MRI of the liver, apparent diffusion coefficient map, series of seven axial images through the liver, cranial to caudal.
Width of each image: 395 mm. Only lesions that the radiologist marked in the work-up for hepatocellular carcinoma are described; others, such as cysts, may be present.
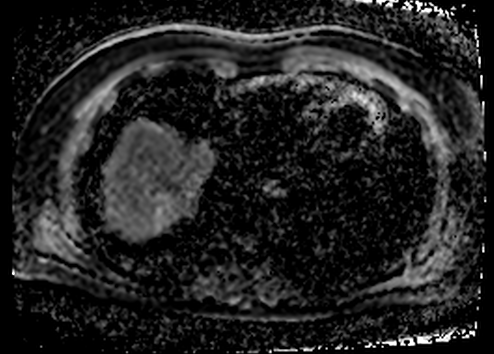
Image 1
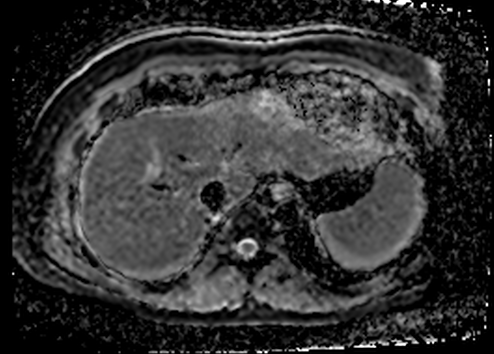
Image 2: A 37 mm segment II lesion can be seen on the ADC map.
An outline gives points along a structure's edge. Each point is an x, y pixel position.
The outline of the lesion in segment II runs through (302, 142) (309, 142) (317, 146) (327, 155) (328, 166) (325, 171) (317, 175) (302, 175) (294, 171) (288, 165) (285, 154) (290, 152).
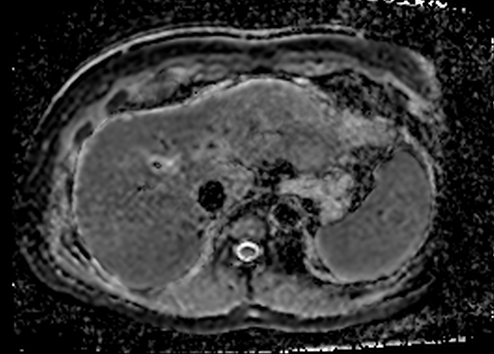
Image 3: The lesion in segment II is seen again. The outline of the lesion in segment II runs through (302, 140) (315, 140) (323, 145) (325, 149) (325, 161) (319, 167) (300, 167) (294, 163) (292, 159) (292, 149) (298, 142).
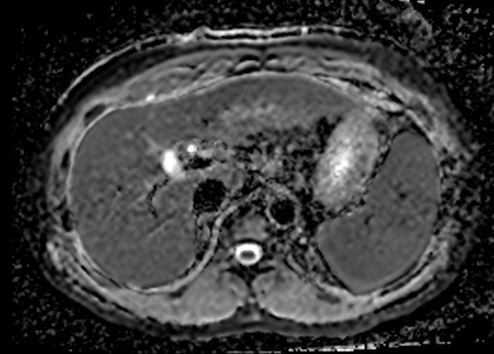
Image 4
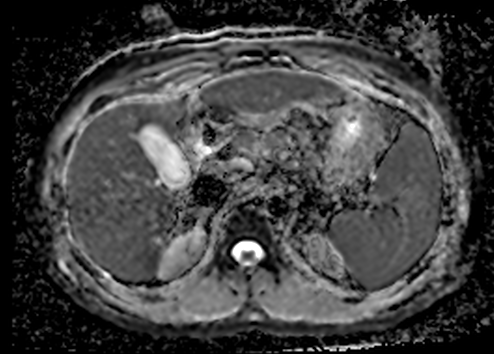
Image 5
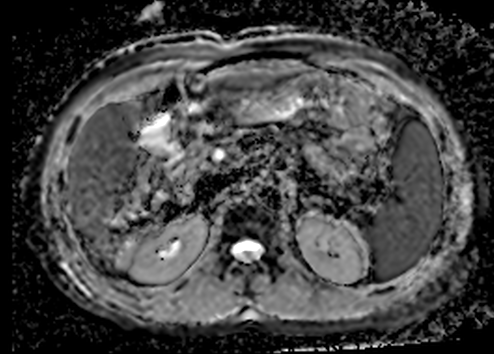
Image 6: A lesion of 12 mm in segment V is visible on the ADC map. Outline of the lesion in segment V: (110, 105) (113, 105) (116, 108) (118, 112) (117, 115) (113, 115) (109, 111).
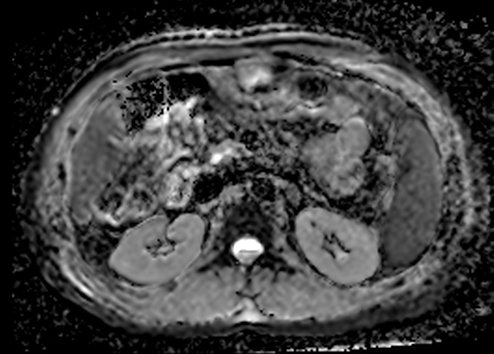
Image 7
- Findings: The 12 mm lesion in segment IV is not visible on the ADC map. The lesion of 9 mm in segment VIII has no correlate on the ADC map. The 6 mm lesion in segment VI has no correlate on the ADC map.
- Impression: Five lesions marked on this exam: 12 mm lesion in segment IV, LR-4, presumed dysplastic nodule; 9 mm segment VIII lesion, LR-4, presumed dysplastic nodule; lesion of 37 mm in segment II, LR-5, HCC by imaging; 12 mm lesion in segment V, LR-5, HCC by imaging; 6 mm segment VI lesion, LR-4, presumed dysplastic nodule. Recorded pattern: multiple tumors; Barcelona criteria: beyond early stage. Background: cirrhosis. The radiologist recorded mild cirrhotic distortion and varices as a sign of portal hypertension.